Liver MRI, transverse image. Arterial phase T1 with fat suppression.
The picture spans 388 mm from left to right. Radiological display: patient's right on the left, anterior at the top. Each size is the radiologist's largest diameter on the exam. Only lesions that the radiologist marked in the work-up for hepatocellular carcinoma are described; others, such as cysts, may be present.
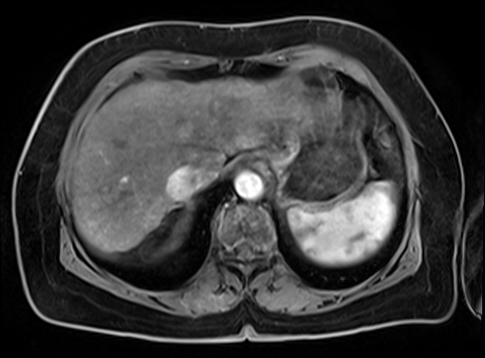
{"findings": "There is a 16 mm observation in segment IV. It is hyperintense in the arterial phase.", "impression": "On the whole exam it was read as LR-3 (intermediate probability of malignancy). The radiologist's working diagnosis was a dysplastic nodule."}